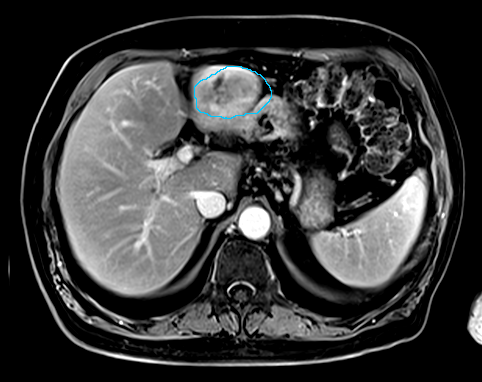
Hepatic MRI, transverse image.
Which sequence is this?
T1 fat-sat after contrast, delayed phase.
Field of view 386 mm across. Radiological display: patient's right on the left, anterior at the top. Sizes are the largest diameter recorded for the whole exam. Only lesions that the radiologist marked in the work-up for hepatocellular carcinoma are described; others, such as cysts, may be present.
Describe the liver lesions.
There is a 6.2 cm mass in segments 2 and 3. It washes out in the delayed phase and is bordered by an enhancing capsule.
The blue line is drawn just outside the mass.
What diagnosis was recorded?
With all sequences, the radiologist's category is LI-RADS category LR-5 (definitely HCC). Diagnosed as hepatocellular carcinoma on imaging.